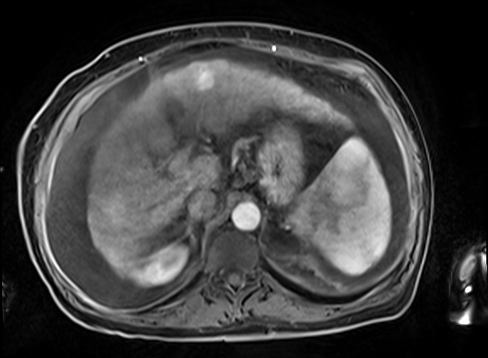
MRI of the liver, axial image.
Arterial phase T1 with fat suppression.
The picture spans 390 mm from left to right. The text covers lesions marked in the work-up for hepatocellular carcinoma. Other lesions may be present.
Findings: There is an observation of 1.8 cm in segment 3. It enhances more than the liver in the arterial phase.
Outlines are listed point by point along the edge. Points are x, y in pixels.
The outline of the observation runs through 205,71 209,71 213,75 214,82 211,87 200,88 200,77.